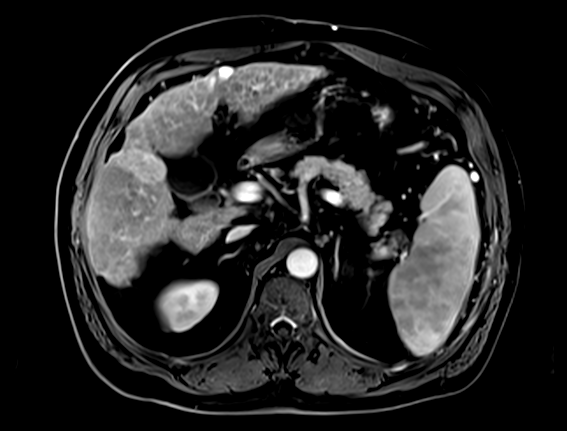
Hepatic MRI, axial image.
T1 fat-sat after contrast, portal venous phase.
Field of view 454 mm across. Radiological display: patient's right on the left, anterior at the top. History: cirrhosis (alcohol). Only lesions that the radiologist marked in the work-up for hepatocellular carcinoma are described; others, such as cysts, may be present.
Description: Observation of 48 mm in segment V. It is brighter than the liver in the portal venous phase. The radiologist also recorded an enhancing capsule in the portal venous phase. Washout in the portal venous phase was recorded for this lesion but is not obvious on this image.
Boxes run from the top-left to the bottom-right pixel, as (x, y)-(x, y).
Position of the observation: (119, 149)-(166, 181).